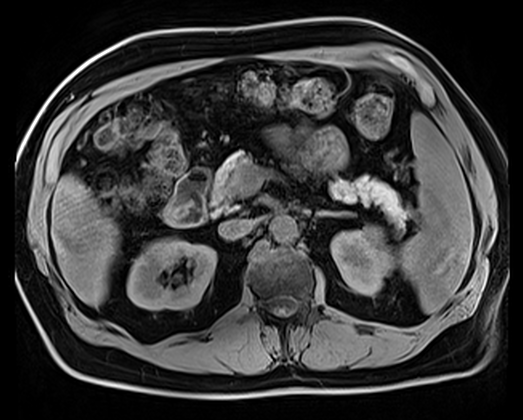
Liver MRI, axial slice.
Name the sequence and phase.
Unenhanced T1 fat-sat.
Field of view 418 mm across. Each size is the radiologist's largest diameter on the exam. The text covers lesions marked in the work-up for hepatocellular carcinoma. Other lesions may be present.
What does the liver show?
There is an 18 mm segment 5 observation. It can be seen on pre-contrast T1. It is cut away from its widest part here.